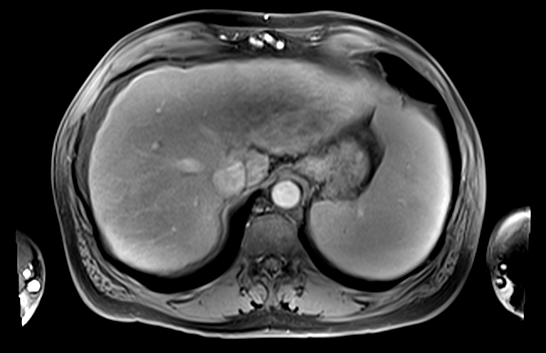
MRI abdomen, liver protocol, axial slice.
Portal venous phase T1 with fat suppression.
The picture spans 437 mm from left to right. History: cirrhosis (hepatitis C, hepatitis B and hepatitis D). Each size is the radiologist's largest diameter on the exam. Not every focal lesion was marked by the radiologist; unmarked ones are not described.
Reading: There is an 18 mm lesion in segment VII. It has nearly the same signal as the liver in the portal venous phase. It is cut away from its widest part here. An enhancing capsule in the portal venous phase was recorded for this lesion. Washout in the portal venous phase was recorded for this lesion and is subtle at most on this image.
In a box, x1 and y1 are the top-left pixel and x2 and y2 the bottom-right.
Bounding box of the lesion: x1=126 y1=182 x2=138 y2=192.
Summary: Reading of the full exam: LR-5 (definitely HCC). Diagnosed as hepatocellular carcinoma on imaging.